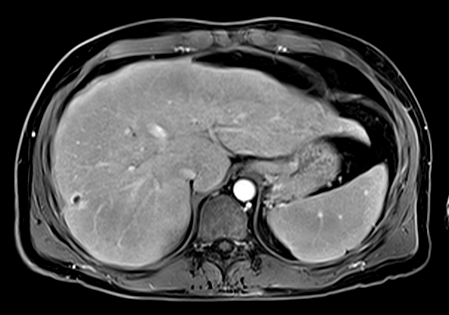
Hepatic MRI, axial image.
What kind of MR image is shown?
Fat-suppressed T1, delayed phase.
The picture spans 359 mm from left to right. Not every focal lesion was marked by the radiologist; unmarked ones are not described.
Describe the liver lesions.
This patient had no HCC. Background: cirrhosis.